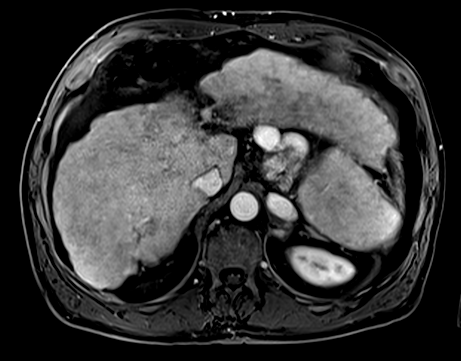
MRI abdomen, liver protocol, transverse image.
Portal venous phase T1 with fat suppression.
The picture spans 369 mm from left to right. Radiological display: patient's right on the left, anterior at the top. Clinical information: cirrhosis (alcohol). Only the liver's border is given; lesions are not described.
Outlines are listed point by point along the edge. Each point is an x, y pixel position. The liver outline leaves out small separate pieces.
Liver outline: (175, 102) (187, 103) (190, 109) (193, 126) (205, 136) (227, 137) (235, 141) (235, 151) (230, 162) (227, 177) (225, 177) (222, 170) (215, 165) (187, 184) (188, 188) (199, 191) (206, 196) (189, 216) (171, 247) (162, 255) (157, 257) (138, 257) (135, 255) (134, 268) (122, 279) (114, 285) (95, 285) (78, 274) (74, 262) (69, 254) (65, 237) (58, 226) (56, 219) (56, 188) (58, 186) (59, 175) (66, 154) (72, 145) (93, 132) (93, 125) (96, 121) (108, 115) (115, 114) (120, 111) (126, 111) (128, 109) (139, 108) (141, 106) (162, 105) (164, 103). A separate part of the liver in this plane: (260, 48) (268, 51) (288, 54) (308, 68) (336, 77) (339, 84) (343, 87) (355, 87) (360, 89) (361, 92) (387, 116) (395, 132) (395, 141) (388, 149) (385, 157) (386, 169) (384, 171) (379, 171) (377, 169) (362, 166) (336, 141) (305, 128) (297, 126) (279, 126) (274, 123) (267, 122) (236, 123) (233, 110) (224, 102) (219, 103) (212, 92) (199, 84) (215, 72) (221, 71) (224, 66) (241, 60).